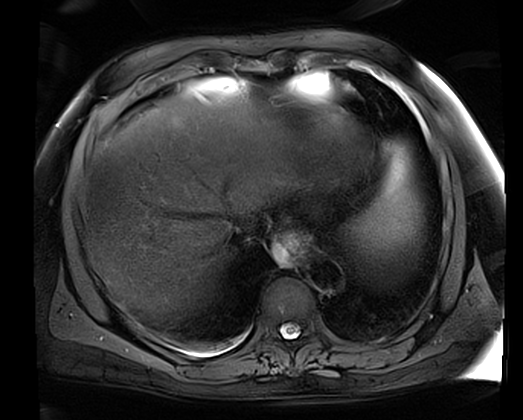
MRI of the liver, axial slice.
Fat-suppressed T2.
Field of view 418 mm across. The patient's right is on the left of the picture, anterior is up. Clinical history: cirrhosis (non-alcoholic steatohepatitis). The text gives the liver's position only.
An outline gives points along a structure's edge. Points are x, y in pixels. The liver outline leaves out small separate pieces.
Liver outline: 220,99 233,99 254,108 275,128 283,143 284,157 289,165 289,183 284,194 277,200 270,202 254,213 241,214 234,220 234,229 228,233 214,255 214,258 217,261 223,261 225,263 228,274 209,306 178,321 161,321 144,315 127,304 118,295 105,274 96,252 92,231 90,229 90,186 92,184 93,176 105,156 120,140 145,119 154,113 167,108 180,107 182,105 193,105 197,102 213,102.